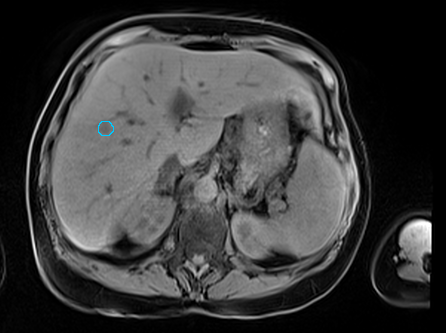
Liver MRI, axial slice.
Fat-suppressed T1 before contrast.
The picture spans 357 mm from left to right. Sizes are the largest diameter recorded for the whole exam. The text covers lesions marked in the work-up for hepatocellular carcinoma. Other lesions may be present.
Findings: There is a 12 mm segment VIII lesion. It has low signal on pre-contrast T1.
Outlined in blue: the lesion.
IMPRESSION: With all sequences, the radiologist's category is LR-4 (probably HCC). Biopsy showed moderately differentiated hepatocellular carcinoma.